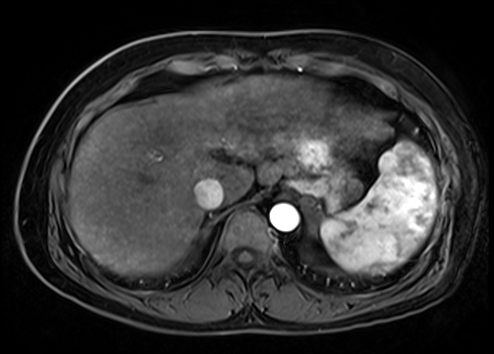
Liver MRI, axial image.
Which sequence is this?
T1 fat-sat after contrast, arterial phase.
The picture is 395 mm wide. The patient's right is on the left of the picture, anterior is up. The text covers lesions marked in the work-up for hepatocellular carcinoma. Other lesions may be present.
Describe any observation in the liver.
There is a 37 mm segment 2 lesion. It is hyperenhancing in the arterial phase.
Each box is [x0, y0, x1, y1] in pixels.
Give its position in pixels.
Bounding box of the lesion: [296, 140, 329, 167].
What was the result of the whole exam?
With all sequences, the radiologist's category is LI-RADS category LR-5 (definitely HCC). Diagnosed as hepatocellular carcinoma on imaging.